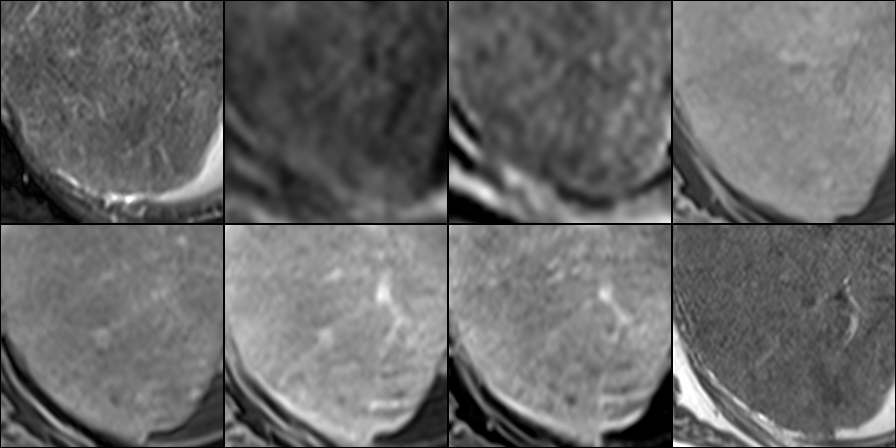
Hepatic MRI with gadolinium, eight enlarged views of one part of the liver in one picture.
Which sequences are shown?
Tiles from left to right. Upper row: fat-suppressed T2; high-b DWI; ADC map; pre-contrast T1. Lower row: arterial phase; portal venous phase; delayed phase; T2 HASTE.
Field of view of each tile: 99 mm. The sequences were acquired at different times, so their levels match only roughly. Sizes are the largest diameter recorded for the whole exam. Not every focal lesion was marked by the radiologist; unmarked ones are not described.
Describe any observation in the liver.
An 11 mm observation in segment VII is seen. It shows arterial phase hyperenhancement. It stays brighter than the liver in the portal venous phase (no washout) and shows no capsule. It has no correlate on T2, on high b-value diffusion, on the ADC map, on pre-contrast T1 or in the delayed phase. There is no restricted diffusion. It is small, is seen only after contrast and enhances in the arterial phase without washout, which fits nodule-like arterial phase hyperenhancement (NAPH).
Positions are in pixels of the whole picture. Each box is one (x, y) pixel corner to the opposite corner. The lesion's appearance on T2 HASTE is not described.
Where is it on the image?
On the portal venous phase tile, the observation lies within (319, 330) to (332, 347).
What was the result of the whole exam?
11 mm observation in segment VII. LI-RADS category LR-3 (intermediate probability of malignancy). Recorded as a presumed dysplastic nodule; not diagnosed as HCC.